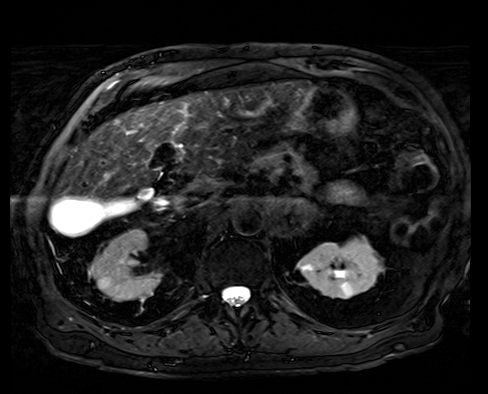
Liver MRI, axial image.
T2 fat-sat.
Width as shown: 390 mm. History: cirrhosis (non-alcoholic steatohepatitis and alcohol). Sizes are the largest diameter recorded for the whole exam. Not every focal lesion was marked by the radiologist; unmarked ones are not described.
Conclusion: No hepatocellular carcinoma was diagnosed in this patient.